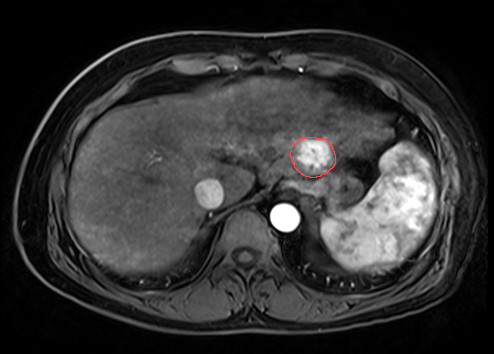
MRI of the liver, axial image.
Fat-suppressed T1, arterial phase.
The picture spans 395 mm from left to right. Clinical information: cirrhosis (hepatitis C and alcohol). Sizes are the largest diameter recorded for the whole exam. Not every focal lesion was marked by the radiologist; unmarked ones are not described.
Reading: 37 mm segment 2 lesion. It is hyperenhancing in the arterial phase.
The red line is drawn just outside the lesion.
Impression: On the whole exam it was read as LR-5, definitely HCC. HCC by imaging criteria.